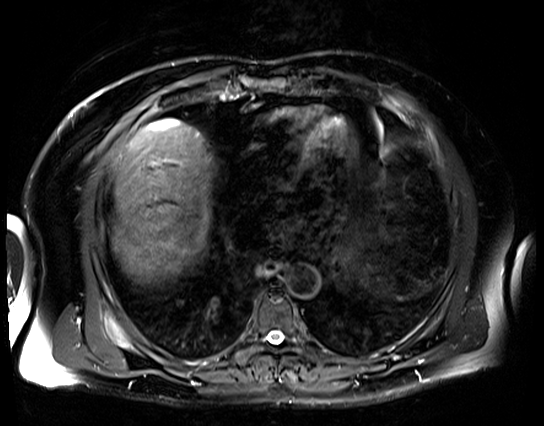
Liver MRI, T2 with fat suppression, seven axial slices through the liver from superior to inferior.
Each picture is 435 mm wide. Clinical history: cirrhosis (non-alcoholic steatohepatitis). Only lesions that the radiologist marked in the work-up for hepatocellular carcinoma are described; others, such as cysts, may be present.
Image 1
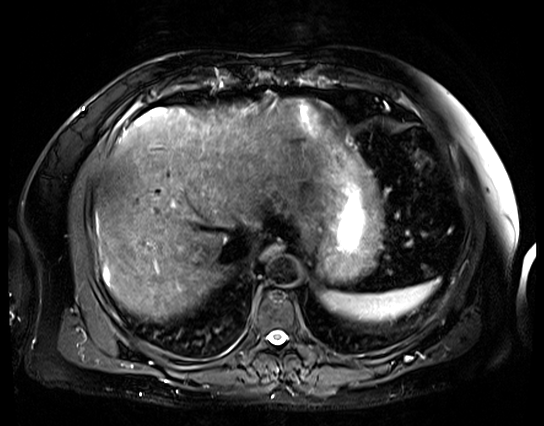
Image 2
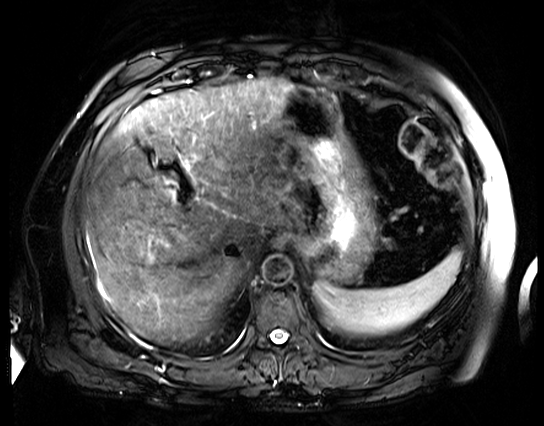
Image 3
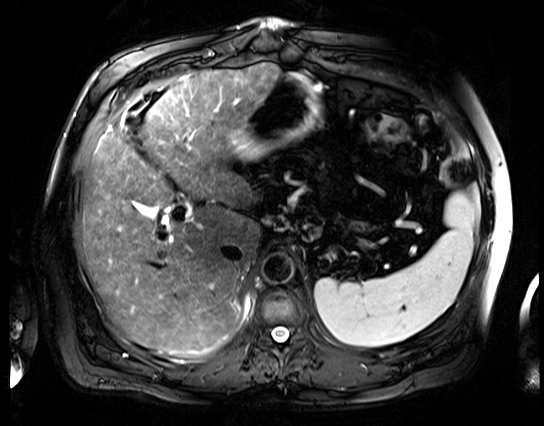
Image 4
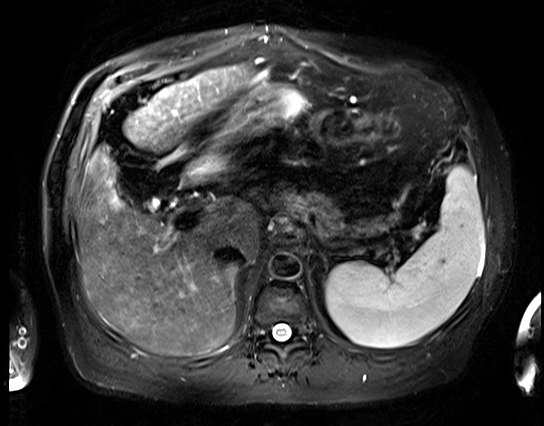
Image 5
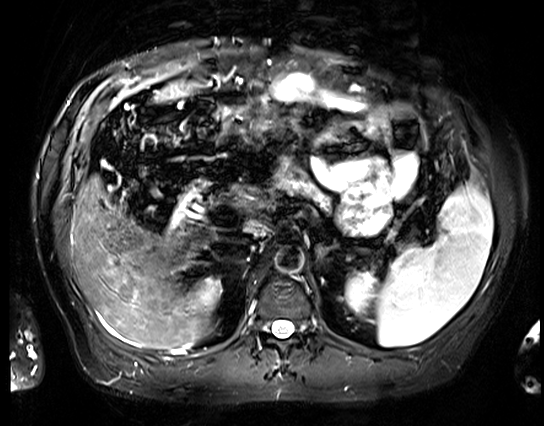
Image 6
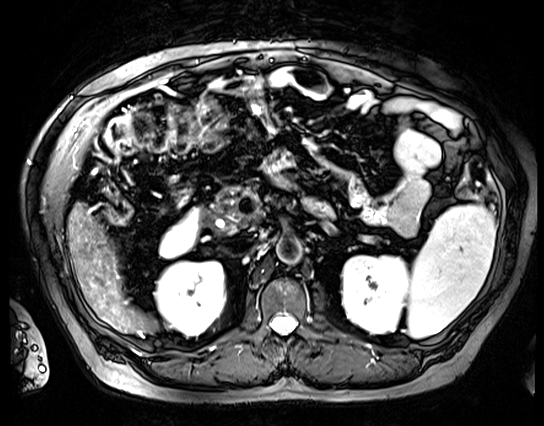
Image 7
- Impression: No hepatocellular carcinoma was diagnosed in this patient.